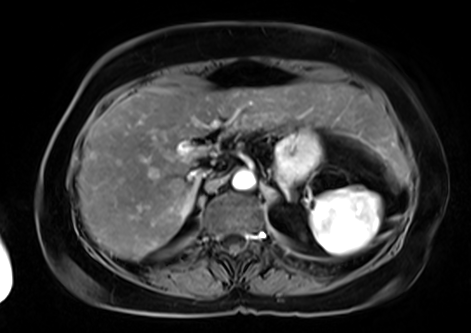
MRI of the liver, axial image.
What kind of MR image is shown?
Arterial phase T1 with fat suppression.
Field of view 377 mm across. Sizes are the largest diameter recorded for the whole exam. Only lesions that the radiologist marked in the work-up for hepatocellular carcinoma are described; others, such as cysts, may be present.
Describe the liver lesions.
A 16 mm lesion in segment 8 is seen. It shows arterial phase hyperenhancement.
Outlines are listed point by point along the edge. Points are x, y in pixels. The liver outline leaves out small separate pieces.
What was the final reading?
Recorded as hepatocellular carcinoma.
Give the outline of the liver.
Liver outline: (305, 87) (347, 88) (359, 92) (368, 100) (397, 137) (398, 149) (406, 166) (406, 181) (401, 191) (392, 167) (384, 154) (371, 143) (354, 134) (323, 128) (288, 126) (264, 131) (240, 130) (223, 139) (218, 139) (219, 134) (231, 127) (233, 124) (229, 118) (215, 119) (211, 127) (206, 132) (184, 137) (176, 141) (167, 151) (168, 156) (173, 161) (190, 168) (183, 176) (187, 184) (191, 188) (198, 186) (187, 214) (172, 234) (158, 245) (144, 251) (132, 259) (109, 251) (96, 239) (84, 212) (83, 141) (91, 127) (111, 109) (145, 89) (255, 90).